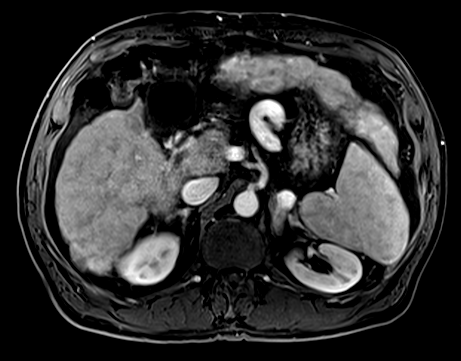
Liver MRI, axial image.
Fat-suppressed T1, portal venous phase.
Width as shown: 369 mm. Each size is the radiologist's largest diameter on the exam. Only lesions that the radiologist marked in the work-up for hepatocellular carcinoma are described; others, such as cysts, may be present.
FINDINGS: 16 mm nodule in segment VII. It remains hyperintense to the liver in the portal venous phase without washout and has no enhancing capsule.
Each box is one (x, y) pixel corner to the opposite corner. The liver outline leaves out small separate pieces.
Position of the nodule: (95, 261) to (110, 272).
Summary: On the whole exam it was read as LI-RADS category LR-3 (intermediate probability of malignancy). Recorded as a presumed dysplastic nodule; not diagnosed as HCC.
The liver lies within (58, 100) to (224, 273). A separate part of the liver in this plane: (222, 57) to (396, 172).